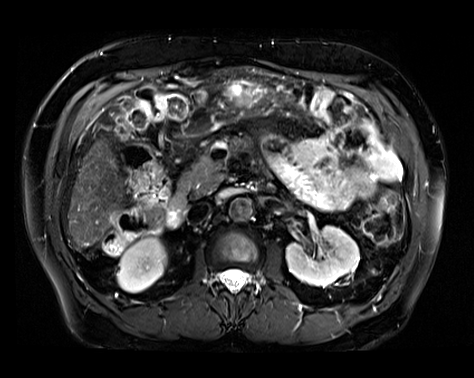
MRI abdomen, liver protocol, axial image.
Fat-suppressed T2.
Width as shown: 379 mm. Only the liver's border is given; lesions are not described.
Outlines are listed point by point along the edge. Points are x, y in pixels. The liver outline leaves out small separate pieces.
The liver's border passes through (101, 142) (104, 142) (113, 167) (117, 173) (118, 201) (99, 231) (87, 239) (82, 239) (76, 231) (73, 221) (74, 199) (78, 191) (79, 182) (88, 156) (94, 147).